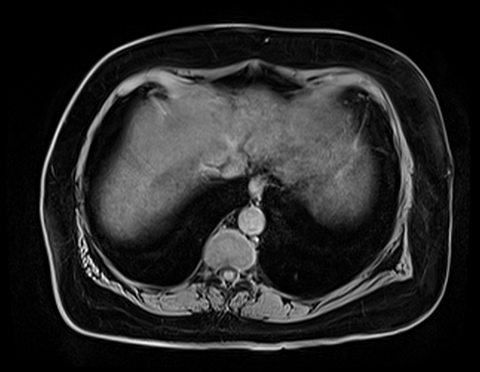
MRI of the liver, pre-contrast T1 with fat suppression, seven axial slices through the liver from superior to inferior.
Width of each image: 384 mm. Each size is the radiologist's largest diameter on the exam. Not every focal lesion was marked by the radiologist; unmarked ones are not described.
1.
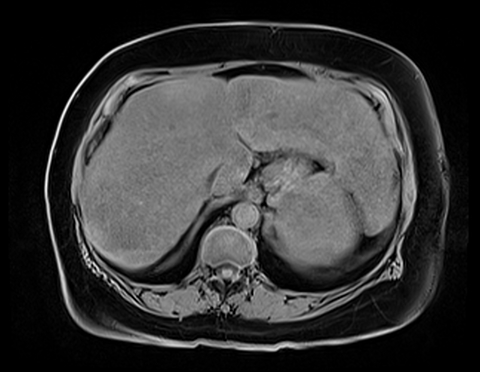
2.
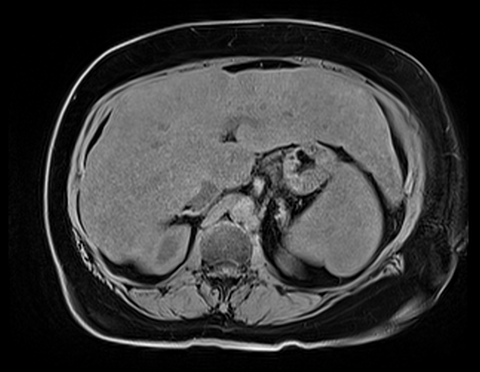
3.
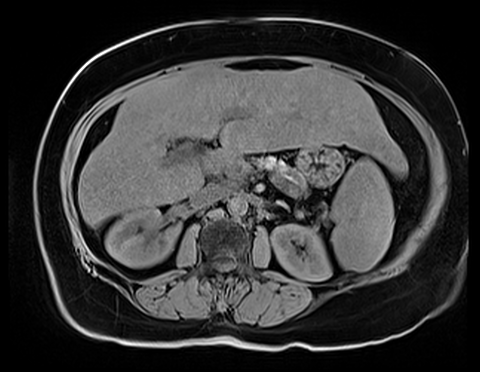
4.
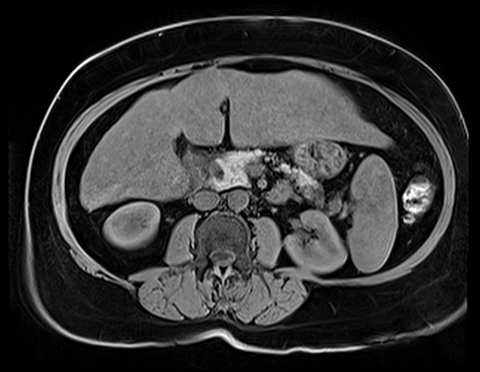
5.
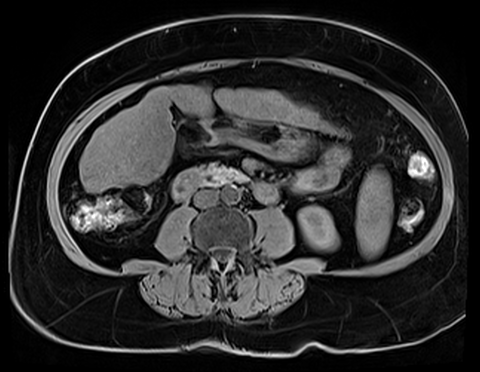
6.
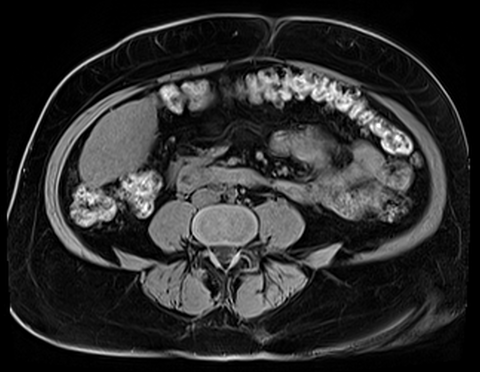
7.
This patient had no HCC. The liver is cirrhotic.